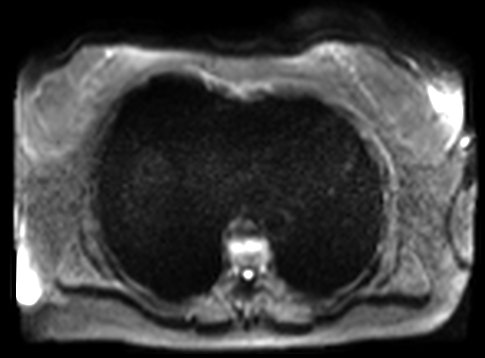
Hepatic MRI, DWI at high b-value (b = 800 s/mm²), series of seven axial images through the liver, cranial to caudal.
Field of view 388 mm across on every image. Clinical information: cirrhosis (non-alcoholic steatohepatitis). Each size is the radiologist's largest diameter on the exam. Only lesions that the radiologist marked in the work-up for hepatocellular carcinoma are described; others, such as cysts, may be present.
Image 1 of 7
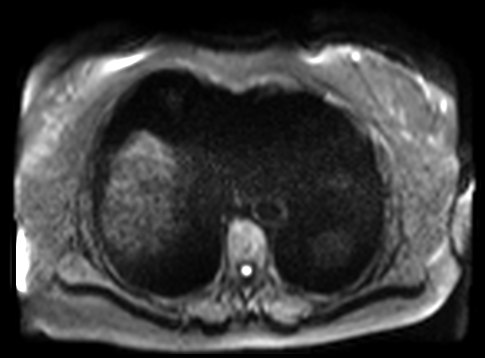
Image 2 of 7
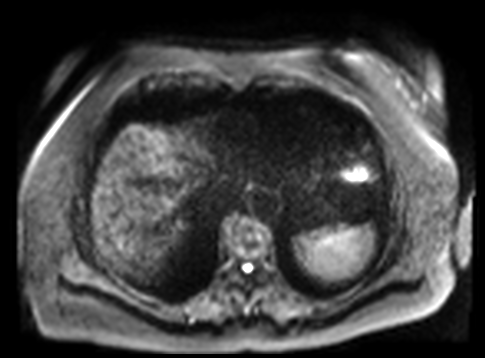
Image 3 of 7
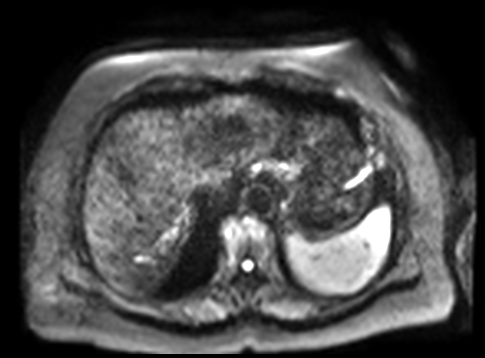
Image 4 of 7
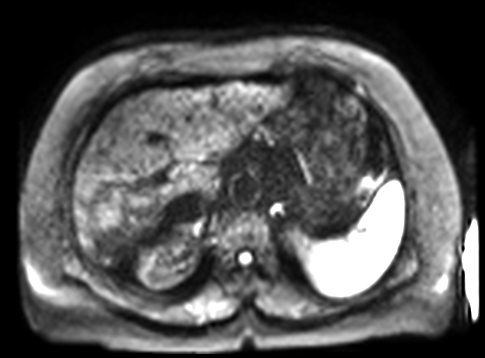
Image 5 of 7: A 30 mm mass in segment 5 is hyperintense on high b-value diffusion.
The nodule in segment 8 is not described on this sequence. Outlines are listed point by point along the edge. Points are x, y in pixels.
The outline of the mass in segment 5 runs through 104,207 117,207 121,214 121,219 118,225 111,232 104,232 97,219 97,214.
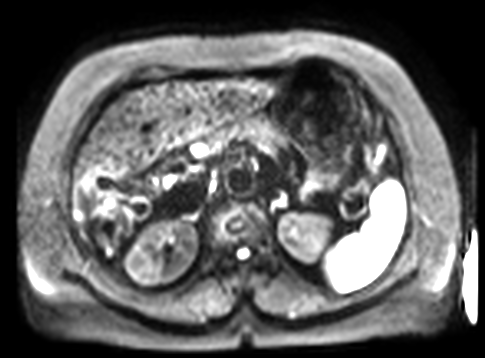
Image 6 of 7
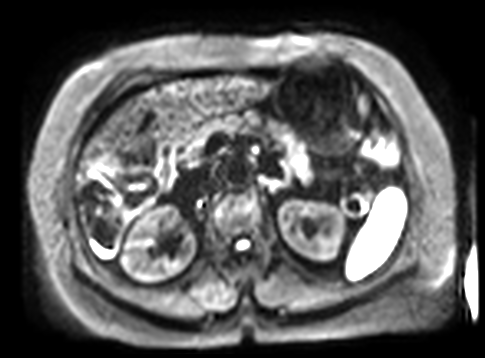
Image 7 of 7
Reading: The 16 mm segment 4 nodule cannot be told from the liver on high b-value diffusion.
Conclusion: Marked on the whole exam (three): 13 mm nodule in segment 8, LR-3, presumed dysplastic nodule; nodule of 16 mm in segment 4, LR-3, presumed dysplastic nodule; 30 mm mass in segment 5, LR-5, biopsy-proven HCC. Single tumor, early stage by the Barcelona criteria. Background liver as recorded for the exam: moderate cirrhotic distortion, a nodular contour and varices as a sign of portal hypertension.